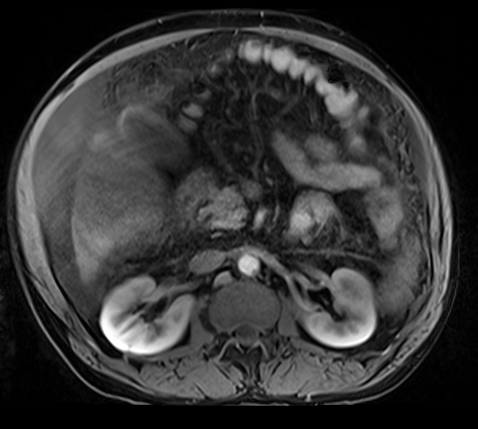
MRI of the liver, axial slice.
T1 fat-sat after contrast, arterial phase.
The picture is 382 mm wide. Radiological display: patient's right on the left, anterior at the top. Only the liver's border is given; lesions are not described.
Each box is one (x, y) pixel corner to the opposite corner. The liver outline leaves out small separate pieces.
The liver lies within (77, 138) to (159, 284).